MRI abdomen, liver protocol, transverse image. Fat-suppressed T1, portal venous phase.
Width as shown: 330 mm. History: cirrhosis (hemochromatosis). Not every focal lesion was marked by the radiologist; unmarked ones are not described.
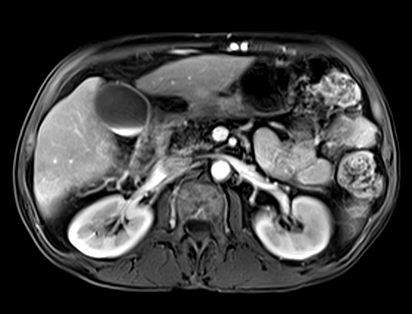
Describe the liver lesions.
This image shows an observation of 15 mm in segment V. It shows no washout in the portal venous phase and has no enhancing capsule.
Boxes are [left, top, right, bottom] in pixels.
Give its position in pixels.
Bounding box of the observation: [98, 142, 107, 156].